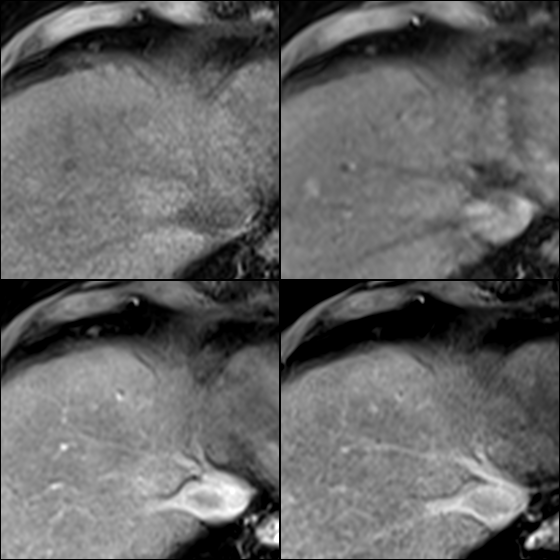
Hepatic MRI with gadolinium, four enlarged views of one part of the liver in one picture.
Top row, left to right: pre-contrast T1; arterial phase. Bottom row: portal venous phase; delayed phase.
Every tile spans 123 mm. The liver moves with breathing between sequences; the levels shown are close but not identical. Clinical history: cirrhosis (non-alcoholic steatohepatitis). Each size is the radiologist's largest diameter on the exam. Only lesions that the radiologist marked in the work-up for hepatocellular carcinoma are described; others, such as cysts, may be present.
This image shows a 1.2 cm observation in segment IV. It is darker than the liver on pre-contrast T1. It shows faint arterial phase hyperenhancement. It is about isointense to the liver in the portal venous phase. It is about isointense to the liver in the delayed phase and has an enhancing capsule. Washout was recorded for this lesion and is subtle at most on these views.
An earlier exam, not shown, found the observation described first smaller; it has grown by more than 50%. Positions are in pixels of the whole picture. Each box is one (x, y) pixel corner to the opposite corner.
On the pre-contrast T1 tile, the observation in segment IV lies within (127, 105) to (150, 128). Major LI-RADS features recorded: arterial phase hyperenhancement, washout, an enhancing capsule and threshold growth. LI-RADS LR-5. HCC by imaging criteria. Also in view: a 9 mm observation in segment VIII (LR-3, presumed dysplastic nodule).